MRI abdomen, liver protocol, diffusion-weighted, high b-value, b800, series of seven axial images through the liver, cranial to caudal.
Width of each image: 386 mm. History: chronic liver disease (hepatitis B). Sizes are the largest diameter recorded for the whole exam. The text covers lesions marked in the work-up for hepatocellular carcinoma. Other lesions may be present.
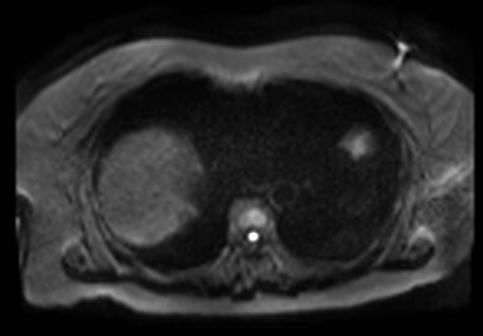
Image 1 of 7
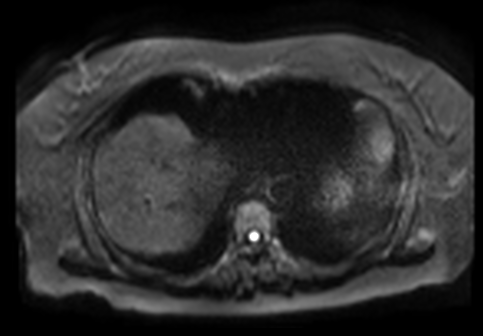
Image 2 of 7
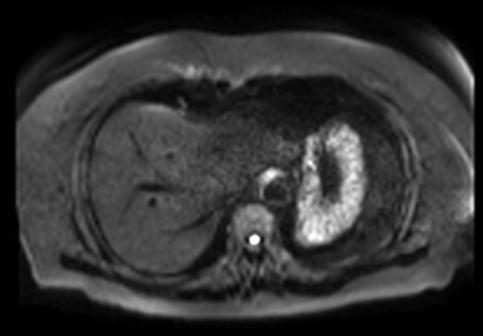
Image 3 of 7
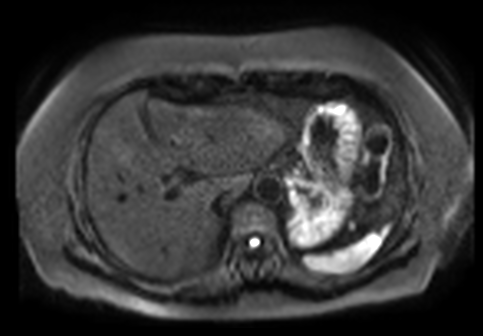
Image 4 of 7
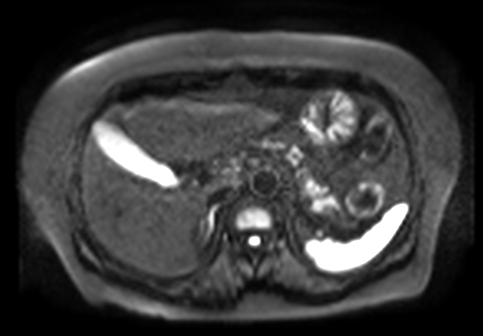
Image 5 of 7
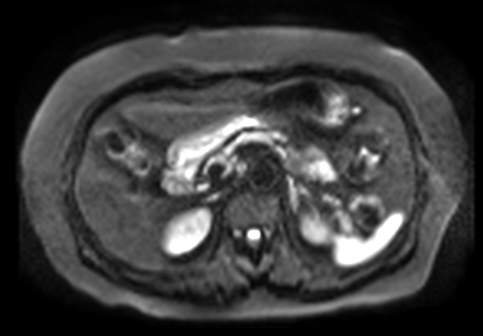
Image 6 of 7
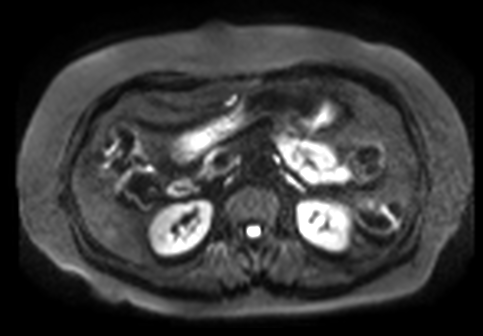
Image 7 of 7
Summary: No hepatocellular carcinoma was diagnosed in this patient.